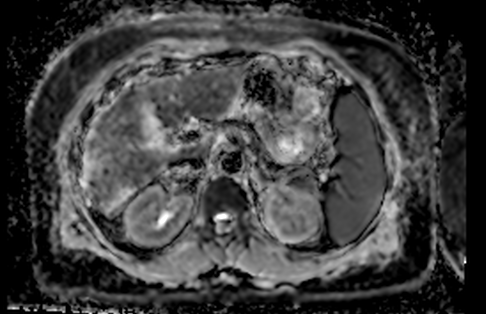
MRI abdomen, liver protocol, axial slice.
Apparent diffusion coefficient map.
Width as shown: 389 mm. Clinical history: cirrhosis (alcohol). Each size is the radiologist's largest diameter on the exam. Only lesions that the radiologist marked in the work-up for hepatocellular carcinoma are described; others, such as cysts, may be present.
There is a 13 mm lesion in segment 5. It is dark on the ADC map.
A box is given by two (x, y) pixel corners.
The lesion lies within (121, 102)-(132, 110).